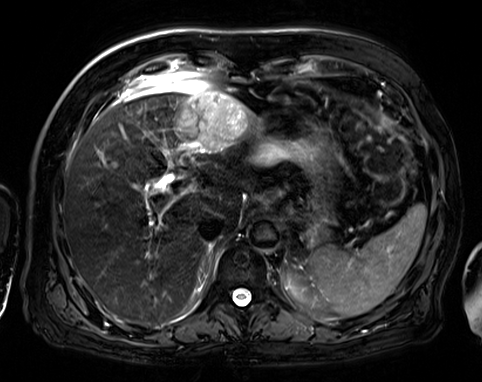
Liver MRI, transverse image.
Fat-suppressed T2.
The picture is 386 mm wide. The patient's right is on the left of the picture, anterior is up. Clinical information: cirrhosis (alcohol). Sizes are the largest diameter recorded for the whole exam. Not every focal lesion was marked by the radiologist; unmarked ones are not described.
There is a mass of 62 mm in segments 2 and 3. It is hyperintense on T2.
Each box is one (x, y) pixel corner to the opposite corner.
Position of the mass: (175, 92) to (248, 151). On the whole exam it was read as LR-5, definitely HCC. HCC by imaging criteria.